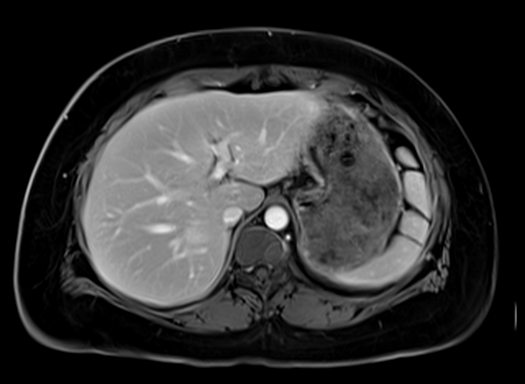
Liver MRI, axial slice.
T1 fat-sat after contrast, delayed phase.
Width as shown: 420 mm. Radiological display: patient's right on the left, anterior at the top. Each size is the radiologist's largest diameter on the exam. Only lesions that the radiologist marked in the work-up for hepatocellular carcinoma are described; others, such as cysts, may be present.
Description: 21 mm lesion in segment 7. It is brighter than the liver in the delayed phase and shows no capsule. Washout in the delayed phase was recorded for this lesion but is not obvious on this image.
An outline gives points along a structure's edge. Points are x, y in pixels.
The outline of the lesion runs through (187, 228) (204, 230) (206, 232) (206, 240) (204, 242) (191, 242) (187, 240) (184, 235).
Impression: With all sequences, the radiologist's category is LR-5, definitely HCC. Biopsy showed well differentiated hepatocellular carcinoma.